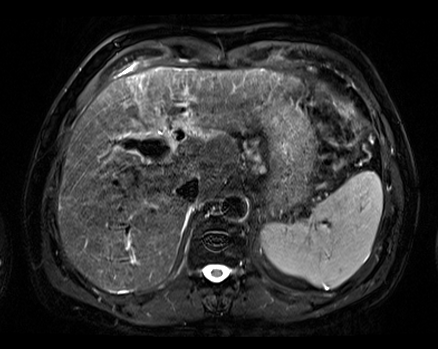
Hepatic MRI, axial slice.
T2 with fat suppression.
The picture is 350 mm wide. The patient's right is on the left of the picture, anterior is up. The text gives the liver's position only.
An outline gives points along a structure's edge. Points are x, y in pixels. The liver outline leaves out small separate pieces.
Liver outline: (159, 69) (179, 70) (184, 72) (274, 72) (284, 75) (290, 82) (290, 88) (289, 92) (274, 102) (253, 122) (248, 130) (232, 134) (228, 142) (234, 147) (236, 164) (207, 201) (203, 204) (200, 204) (199, 202) (203, 192) (203, 182) (197, 176) (192, 176) (183, 180) (174, 189) (174, 198) (177, 201) (189, 204) (189, 207) (184, 223) (178, 234) (175, 250) (166, 270) (160, 277) (154, 282) (142, 284) (140, 286) (107, 286) (94, 280) (78, 266) (72, 257) (66, 242) (62, 224) (62, 193) (67, 166) (80, 124) (86, 113) (103, 94) (125, 78).